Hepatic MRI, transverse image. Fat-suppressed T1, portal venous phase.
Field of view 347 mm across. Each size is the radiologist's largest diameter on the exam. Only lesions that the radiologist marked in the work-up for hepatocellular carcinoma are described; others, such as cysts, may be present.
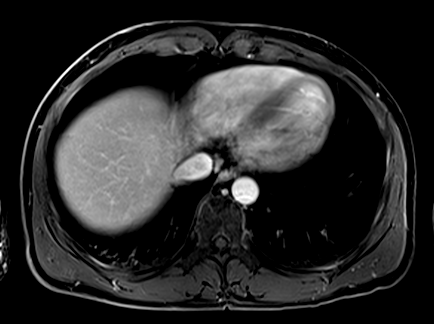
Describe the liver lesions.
No hepatocellular carcinoma was diagnosed in this patient. Chronic liver disease without cirrhosis.
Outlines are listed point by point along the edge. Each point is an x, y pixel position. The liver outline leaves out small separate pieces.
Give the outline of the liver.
The outline of the liver runs through 140,89 150,89 161,94 177,111 196,144 193,150 175,166 169,177 169,184 171,186 169,197 158,208 129,230 117,233 103,232 90,227 78,218 71,208 60,185 59,170 57,168 57,146 63,132 76,118 88,109 117,93.